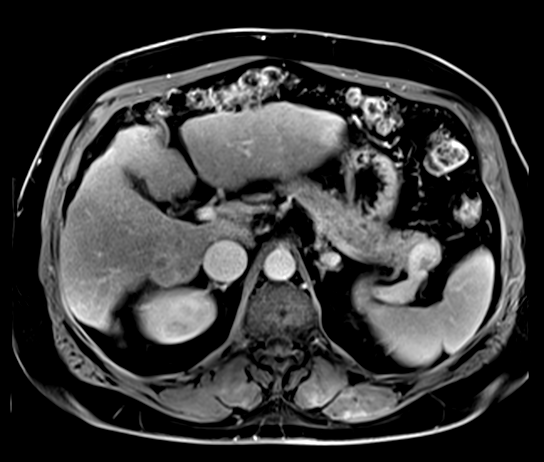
MRI abdomen, liver protocol, transverse image.
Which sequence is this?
Fat-suppressed T1, delayed phase.
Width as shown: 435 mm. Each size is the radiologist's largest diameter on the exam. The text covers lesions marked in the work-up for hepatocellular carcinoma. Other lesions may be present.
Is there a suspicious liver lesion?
Mass of 3.2 cm in segment VI. It has nearly the same signal as the liver in the delayed phase and is bordered by an enhancing capsule. Washout in the delayed phase was recorded for this lesion and is subtle at most on this image.
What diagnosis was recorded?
Reading of the full exam: LR-5, definitely HCC. Diagnosed as hepatocellular carcinoma on imaging.